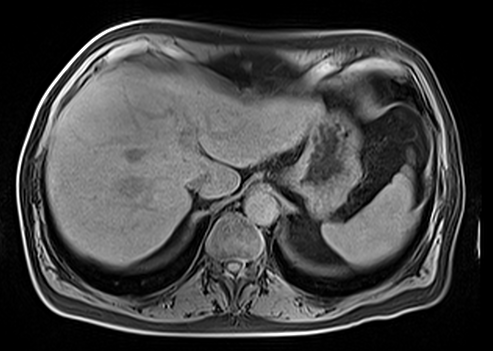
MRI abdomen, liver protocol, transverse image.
Fat-suppressed T1 before contrast.
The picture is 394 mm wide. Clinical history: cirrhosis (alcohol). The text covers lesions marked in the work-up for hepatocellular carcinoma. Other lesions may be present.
FINDINGS: An observation of 30 mm in segment 7 is seen. It is hypointense on pre-contrast T1.
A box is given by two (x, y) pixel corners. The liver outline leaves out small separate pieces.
Position of the observation: (122, 174)-(148, 201).
Summary: On the whole exam it was read as LI-RADS category LR-5 (definitely HCC). Tissue diagnosis: poorly differentiated HCC.
Bounding box of the liver: (47, 65)-(323, 264).